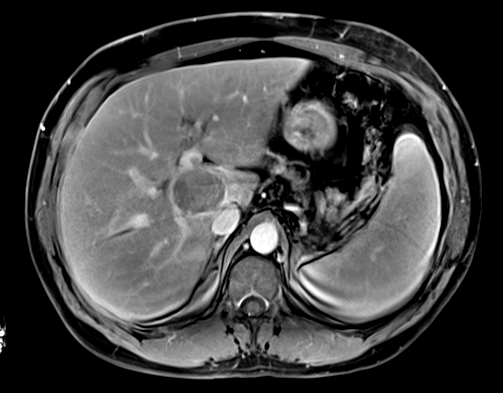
Liver MRI, axial slice.
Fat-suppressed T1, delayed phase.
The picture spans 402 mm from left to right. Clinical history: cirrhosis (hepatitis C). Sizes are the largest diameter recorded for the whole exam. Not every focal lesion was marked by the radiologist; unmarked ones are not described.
Description: There is a 70 mm lesion in segment 1. It is darker than the liver in the delayed phase (washout) and has an enhancing capsule.
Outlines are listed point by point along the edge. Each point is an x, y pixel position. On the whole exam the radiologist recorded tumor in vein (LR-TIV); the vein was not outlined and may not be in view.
The outline of the lesion runs through 193,159 198,159 201,167 218,168 251,189 249,204 235,199 212,213 181,215 173,205 173,187 178,176 193,167.